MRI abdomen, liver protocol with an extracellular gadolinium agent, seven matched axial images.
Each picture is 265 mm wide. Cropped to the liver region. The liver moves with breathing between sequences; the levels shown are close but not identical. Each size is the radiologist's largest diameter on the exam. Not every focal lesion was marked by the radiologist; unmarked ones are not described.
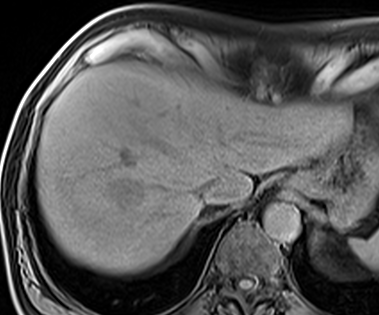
Image 1 of 7: Pre-contrast T1 with fat suppression. A mass of 30 mm in segment 7 is hypointense on pre-contrast T1.
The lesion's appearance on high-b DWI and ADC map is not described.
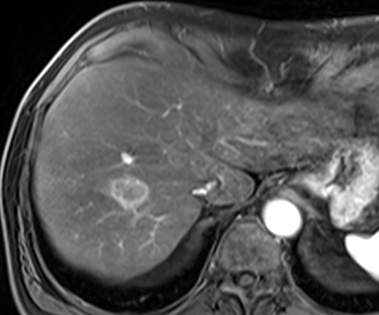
Image 2 of 7: Fat-suppressed T1, arterial phase. The mass is hyperenhancing in the arterial phase.
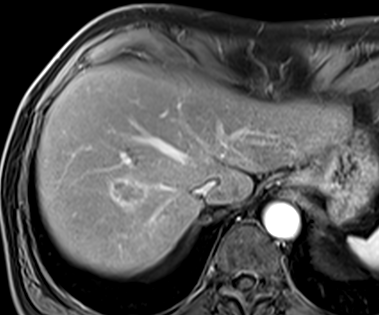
Image 3 of 7: Portal venous phase T1 with fat suppression. The mass shows subtle washout in the portal venous phase and has an enhancing capsule.
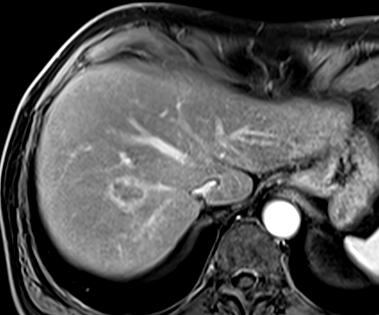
Image 4 of 7: Delayed phase T1 with fat suppression. The mass washes out in the delayed phase and has an enhancing capsule.
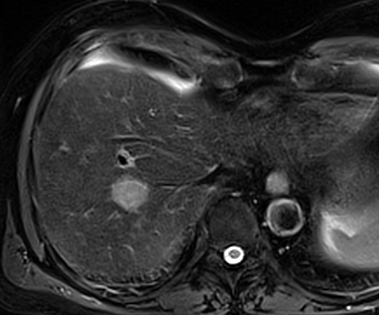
Image 5 of 7: T2 with fat suppression. The mass is brighter than the liver on T2.
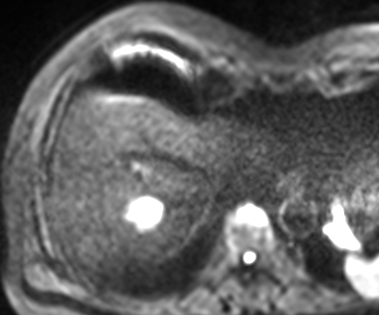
Image 6 of 7: Diffusion-weighted, high b-value (b = 800).
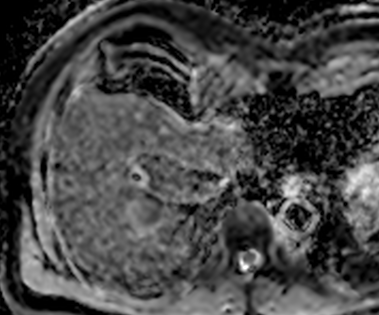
Image 7 of 7: ADC map.
Major features: arterial phase hyperenhancement, washout and an enhancing capsule. LI-RADS category LR-5 (definitely HCC). Biopsy: poorly differentiated hepatocellular carcinoma.